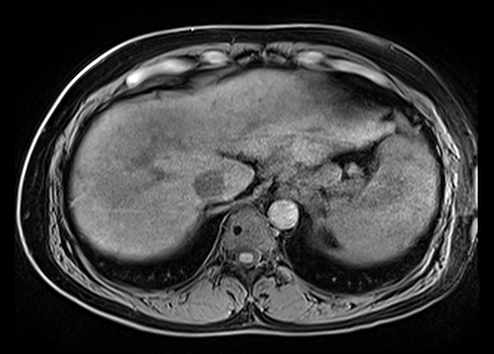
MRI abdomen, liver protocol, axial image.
Pre-contrast T1 with fat suppression.
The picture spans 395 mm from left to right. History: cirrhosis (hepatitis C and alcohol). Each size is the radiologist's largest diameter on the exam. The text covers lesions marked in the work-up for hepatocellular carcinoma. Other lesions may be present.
37 mm lesion in segment 2. It has nearly the same signal as the liver on pre-contrast T1.
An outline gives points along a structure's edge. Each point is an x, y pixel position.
Outline of the lesion: 312,132 322,132 328,136 331,144 331,152 320,163 300,162 292,154 291,145 299,136. On the whole exam it was read as LR-5 (definitely HCC). HCC by imaging criteria.